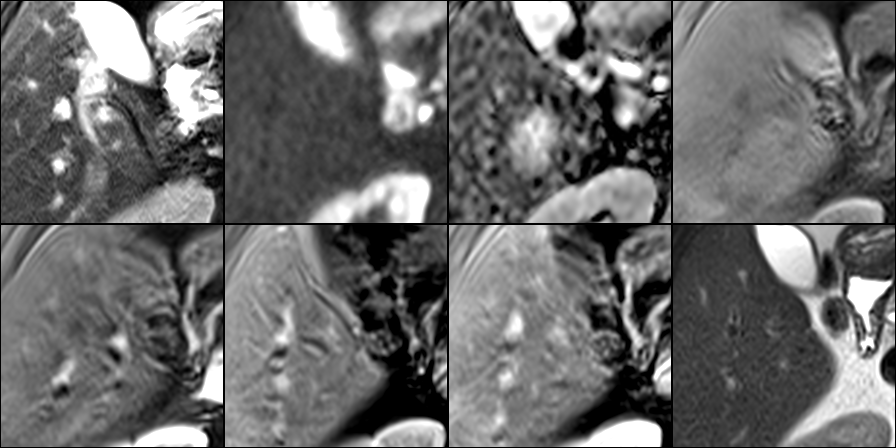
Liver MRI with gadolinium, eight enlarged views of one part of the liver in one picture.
Top row, left to right: fat-suppressed T2; high-b DWI; ADC map; pre-contrast T1. Bottom row: arterial phase; portal venous phase; delayed phase; T2 HASTE.
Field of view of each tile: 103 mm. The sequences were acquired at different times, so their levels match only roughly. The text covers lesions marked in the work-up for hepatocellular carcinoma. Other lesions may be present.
Conclusion: No HCC was found on this exam. Background: cirrhosis.